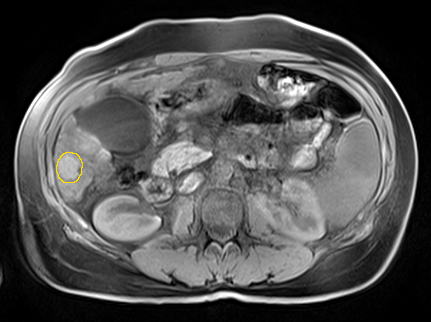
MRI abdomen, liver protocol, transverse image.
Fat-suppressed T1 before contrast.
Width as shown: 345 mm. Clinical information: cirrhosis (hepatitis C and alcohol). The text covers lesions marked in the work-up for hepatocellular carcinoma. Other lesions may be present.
- Findings: 21 mm observation in segment VI. It is hyperintense on pre-contrast T1.
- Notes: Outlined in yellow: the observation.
- Impression: Reading of the full exam: LR-5, definitely HCC. HCC by imaging criteria.